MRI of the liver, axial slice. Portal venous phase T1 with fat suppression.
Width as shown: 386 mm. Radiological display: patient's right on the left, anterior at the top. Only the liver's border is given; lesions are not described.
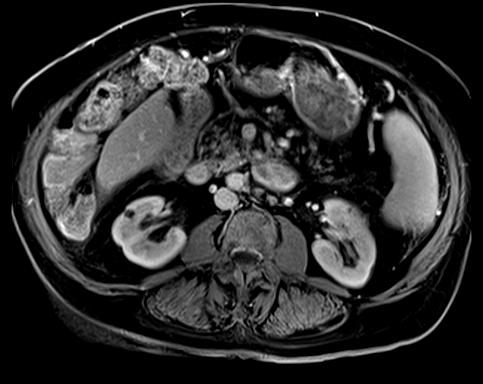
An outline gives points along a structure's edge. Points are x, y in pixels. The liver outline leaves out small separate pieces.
The outline of the liver runs through 160,92 166,95 163,100 163,105 169,114 169,125 166,131 160,138 151,155 143,164 133,171 124,174 111,186 107,186 101,179 100,167 105,156 106,146 111,136 136,111 147,105.